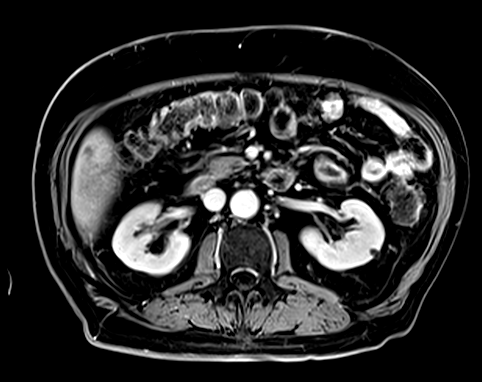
MRI abdomen, liver protocol, transverse image.
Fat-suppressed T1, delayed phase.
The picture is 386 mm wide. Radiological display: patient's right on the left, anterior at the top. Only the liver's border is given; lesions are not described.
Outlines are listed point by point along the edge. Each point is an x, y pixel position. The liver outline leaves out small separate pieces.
The outline of the liver runs through (99, 129) (104, 130) (109, 135) (109, 156) (110, 163) (112, 165) (113, 178) (115, 180) (115, 188) (110, 199) (106, 216) (98, 232) (94, 237) (87, 237) (79, 231) (74, 223) (72, 213) (69, 208) (71, 163) (74, 157) (74, 150) (91, 132).